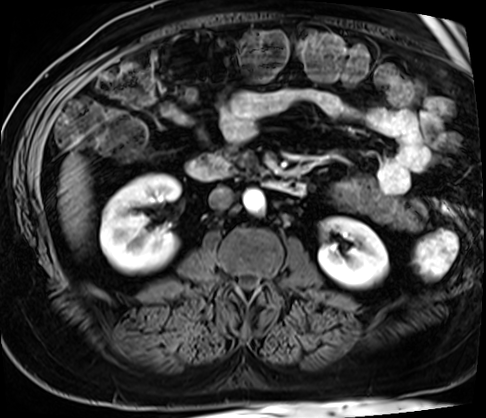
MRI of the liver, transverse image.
Arterial phase T1 with fat suppression.
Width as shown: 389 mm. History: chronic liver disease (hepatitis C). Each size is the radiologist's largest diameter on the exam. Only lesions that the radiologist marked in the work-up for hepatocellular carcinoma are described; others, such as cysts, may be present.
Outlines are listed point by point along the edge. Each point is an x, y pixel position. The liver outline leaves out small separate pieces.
The liver's border passes through 74,153 82,157 86,163 90,191 89,228 87,238 82,247 71,241 64,227 64,220 62,217 62,196 60,192 61,174 66,161.